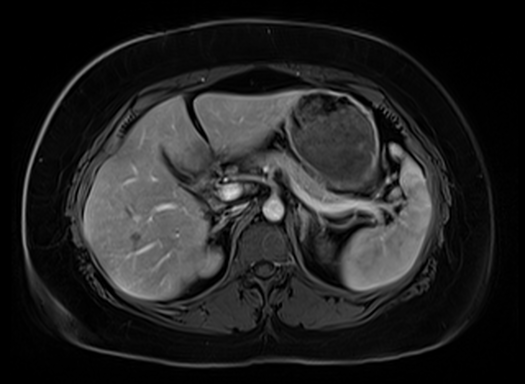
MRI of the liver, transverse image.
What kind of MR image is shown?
T1 fat-sat after contrast, arterial phase.
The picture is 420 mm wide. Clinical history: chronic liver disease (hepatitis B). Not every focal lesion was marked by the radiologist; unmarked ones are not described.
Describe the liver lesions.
This image shows a 14 mm nodule in segment V. It is darker than the liver in the arterial phase. This slice passes off its center.
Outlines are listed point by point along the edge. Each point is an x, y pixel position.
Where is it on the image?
The outline of the nodule runs through 200,208 203,208 207,212 207,219 202,219 199,216.
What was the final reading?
Reading of the full exam: LI-RADS category LR-2 (probably benign). Recorded as a hemangioma.